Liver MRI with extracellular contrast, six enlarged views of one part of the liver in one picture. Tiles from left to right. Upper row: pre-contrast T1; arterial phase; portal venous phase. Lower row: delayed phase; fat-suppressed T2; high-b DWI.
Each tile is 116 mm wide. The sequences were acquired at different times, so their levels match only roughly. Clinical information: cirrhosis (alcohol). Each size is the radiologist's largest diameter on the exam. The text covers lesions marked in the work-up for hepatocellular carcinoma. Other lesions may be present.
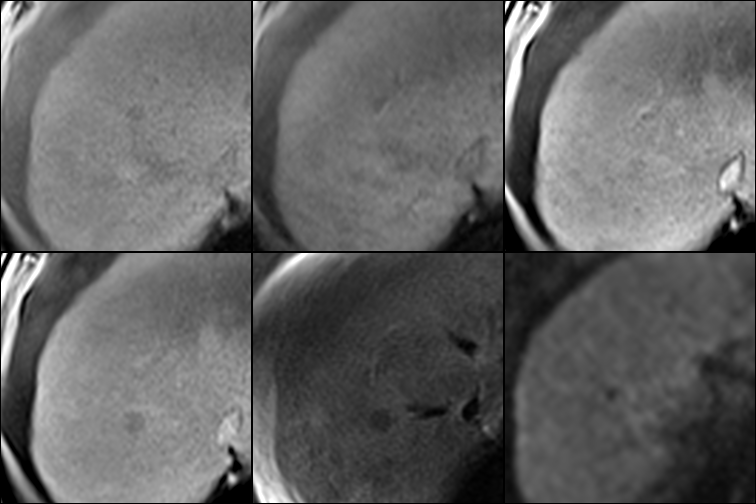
Findings: This image shows a 15 mm lesion in segment 7. It is slightly brighter than the liver on pre-contrast T1. It is hyperintense in the arterial phase. It has nearly the same signal as the liver in the portal venous phase. It shows washout in the delayed phase. It is visible on T2. It is not visible on high b-value diffusion. An enhancing capsule in the delayed phase was recorded for this lesion.
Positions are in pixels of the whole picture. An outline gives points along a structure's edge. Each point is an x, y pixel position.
Outline of the lesion on the arterial phase tile: (375, 155) (390, 155) (395, 160) (395, 169) (401, 173) (398, 182) (387, 181) (381, 176) (375, 178) (367, 176) (367, 161). Outline of the lesion on the pre-contrast T1 tile: (129, 155) (149, 167) (149, 171) (143, 174) (135, 185) (119, 173) (119, 165).
Summary: 15 mm segment 7 lesion. LR-5 (definitely HCC). Tissue diagnosis: moderately differentiated HCC.